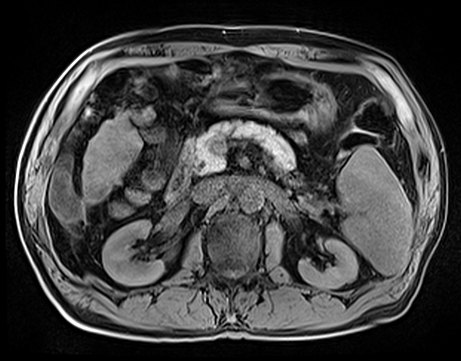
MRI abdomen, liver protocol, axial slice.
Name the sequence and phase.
Unenhanced T1 fat-sat.
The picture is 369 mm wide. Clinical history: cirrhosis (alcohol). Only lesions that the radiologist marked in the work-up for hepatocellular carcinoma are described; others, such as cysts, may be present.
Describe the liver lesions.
There is an observation of 23 mm in segment VI. It is darker than the liver on pre-contrast T1.
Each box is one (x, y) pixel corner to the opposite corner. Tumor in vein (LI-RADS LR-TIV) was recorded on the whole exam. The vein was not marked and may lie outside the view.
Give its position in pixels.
Bounding box of the observation: (86, 182) to (109, 200).